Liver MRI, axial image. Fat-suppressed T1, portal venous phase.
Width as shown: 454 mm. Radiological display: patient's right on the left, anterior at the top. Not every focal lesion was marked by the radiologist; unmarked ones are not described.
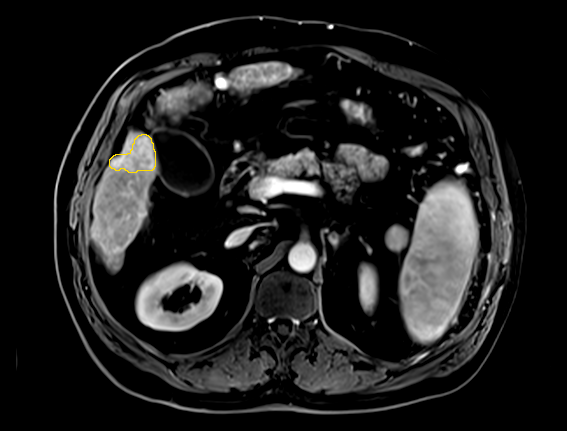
Lesion of 48 mm in segment V. It is brighter than the liver in the portal venous phase and is bordered by an enhancing capsule. The radiologist also recorded washout in the portal venous phase, which is hard to see on this image.
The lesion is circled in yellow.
Reading of the full exam: LR-5, definitely HCC. Biopsy: well differentiated hepatocellular carcinoma.